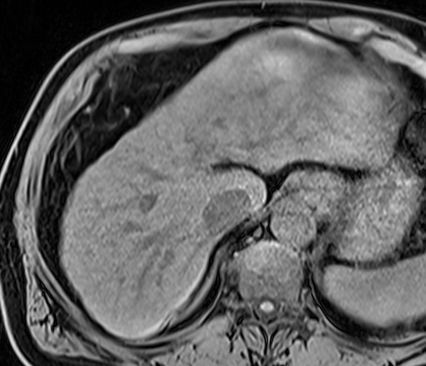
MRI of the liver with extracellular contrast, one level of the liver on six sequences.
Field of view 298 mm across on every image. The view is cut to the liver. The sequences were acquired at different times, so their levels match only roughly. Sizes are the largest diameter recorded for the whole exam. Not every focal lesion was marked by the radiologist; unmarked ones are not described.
(1/6) Unenhanced T1 fat-sat. The 21 mm segment 6 lesion is not visible on pre-contrast T1.
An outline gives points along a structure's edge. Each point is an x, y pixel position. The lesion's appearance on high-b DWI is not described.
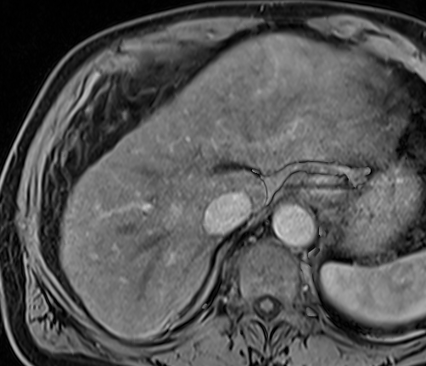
(2/6) T1 fat-sat after contrast, arterial phase. The lesion is hyperenhancing in the arterial phase. Outline of the lesion: 180,195 184,195 188,198 192,205 191,218 187,223 178,223 171,216 171,204.
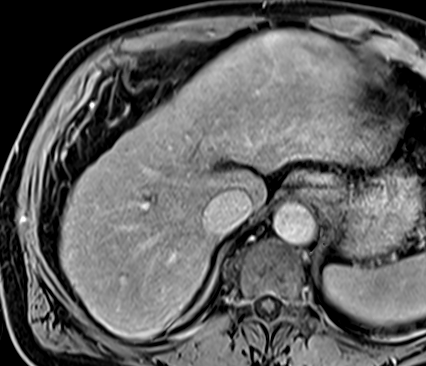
(3/6) Fat-suppressed T1, portal venous phase. The lesion is about isointense to the liver in the portal venous phase. The outline of the lesion runs through 176,198 184,199 187,207 186,215 180,221 170,219 167,214 168,203.
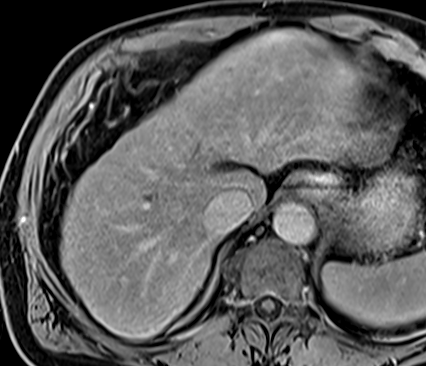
(4/6) Fat-suppressed T1, delayed phase. The lesion has nearly the same signal as the liver in the delayed phase. Outline of the lesion: 180,193 184,193 188,201 188,206 183,217 177,219 172,216 169,203 174,195.
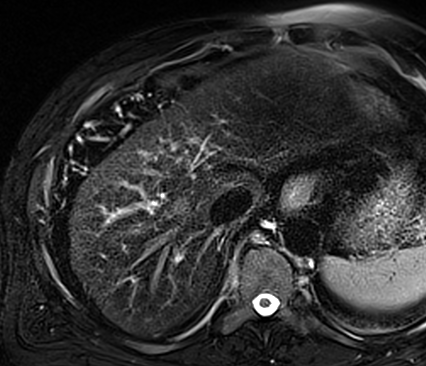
(5/6) T2 with fat suppression. The lesion is mildly hyperintense on T2. The outline of the lesion runs through 179,199 185,201 184,209 181,214 175,212 175,203.
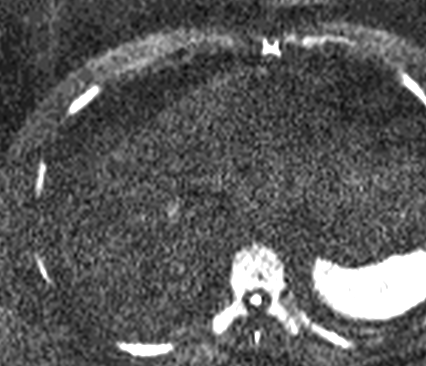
(6/6) Diffusion-weighted, high b-value (b = 800).
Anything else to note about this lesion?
An enhancing capsule in the delayed phase was recorded for this lesion. Washout was recorded for this lesion and is subtle at most on these images.
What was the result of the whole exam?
21 mm segment 6 lesion. LI-RADS LR-5. Biopsy: well differentiated hepatocellular carcinoma.